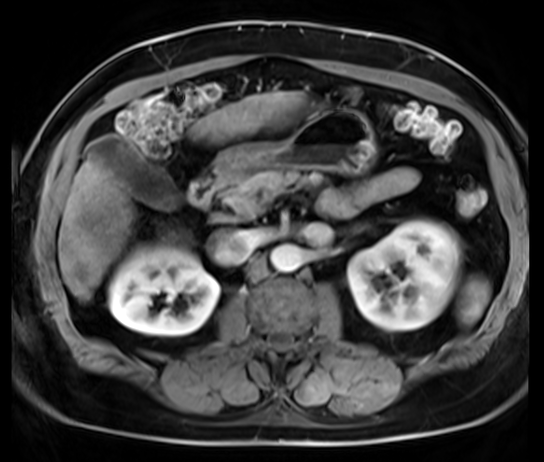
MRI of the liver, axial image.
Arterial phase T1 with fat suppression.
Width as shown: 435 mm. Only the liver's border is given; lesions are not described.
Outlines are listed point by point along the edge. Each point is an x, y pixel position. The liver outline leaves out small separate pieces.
The outline of the liver runs through 94,167 118,188 124,198 132,221 127,235 105,264 104,269 99,279 94,284 88,299 83,300 76,296 66,282 61,263 61,246 66,217 77,182 83,170. A separate part of the liver in this plane: 289,95 305,95 307,101 304,107 282,120 274,121 255,131 222,138 201,137 194,135 193,133 193,128 197,125 246,100.